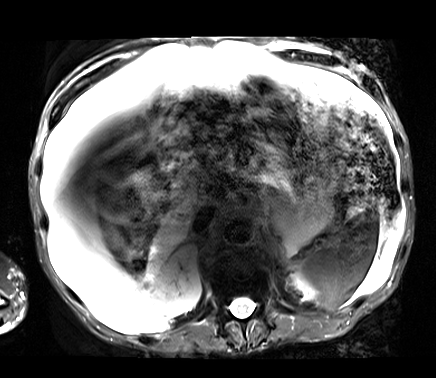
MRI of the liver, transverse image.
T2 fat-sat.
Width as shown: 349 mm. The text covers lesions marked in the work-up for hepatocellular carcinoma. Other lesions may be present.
{"impression": "This patient had no HCC. Background: cirrhosis."}